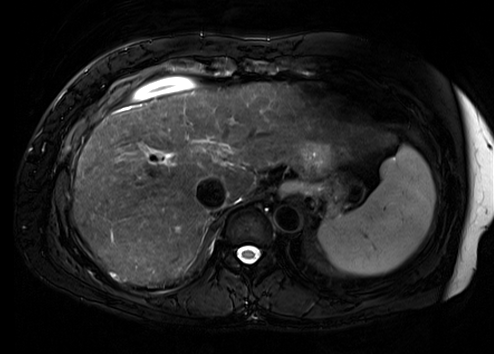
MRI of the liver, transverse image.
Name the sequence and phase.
T2 fat-sat.
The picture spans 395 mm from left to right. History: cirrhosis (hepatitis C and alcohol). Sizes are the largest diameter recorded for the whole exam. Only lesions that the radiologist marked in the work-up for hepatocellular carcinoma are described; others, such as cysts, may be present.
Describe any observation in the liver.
37 mm segment 2 lesion. It is hyperintense on T2.
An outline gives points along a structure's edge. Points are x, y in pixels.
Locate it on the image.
Outline of the lesion: 305,141 313,141 329,146 333,153 333,166 330,170 315,171 308,169 301,163 299,158 299,145.
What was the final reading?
With all sequences, the radiologist's category is LI-RADS LR-5. Diagnosed as hepatocellular carcinoma on imaging.